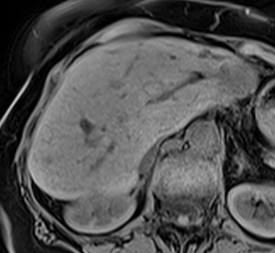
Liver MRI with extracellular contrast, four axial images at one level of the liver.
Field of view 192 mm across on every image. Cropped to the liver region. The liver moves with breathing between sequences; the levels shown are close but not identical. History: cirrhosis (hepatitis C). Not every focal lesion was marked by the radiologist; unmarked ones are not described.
(1/4) Pre-contrast T1 with fat suppression. An observation of 32 mm in the liver has low signal on pre-contrast T1.
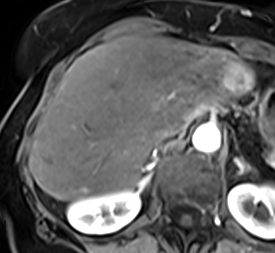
(2/4) Fat-suppressed T1, arterial phase. The observation enhances more than the liver in the arterial phase.
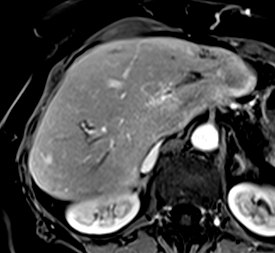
(3/4) Portal venous phase T1 with fat suppression. The observation is darker than the liver in the portal venous phase (washout) and is bordered by an enhancing capsule.
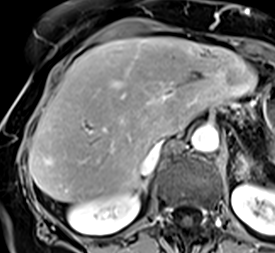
(4/4) T1 fat-sat after contrast, delayed phase. The observation is partly darker than the liver in the delayed phase (subtle washout) and has an enhancing capsule.
Conclusion: 32 mm observation in the liver. Further features on the exam: fat in the lesion and necrosis. LR-5, definitely HCC. Biopsy: moderately differentiated hepatocellular carcinoma.